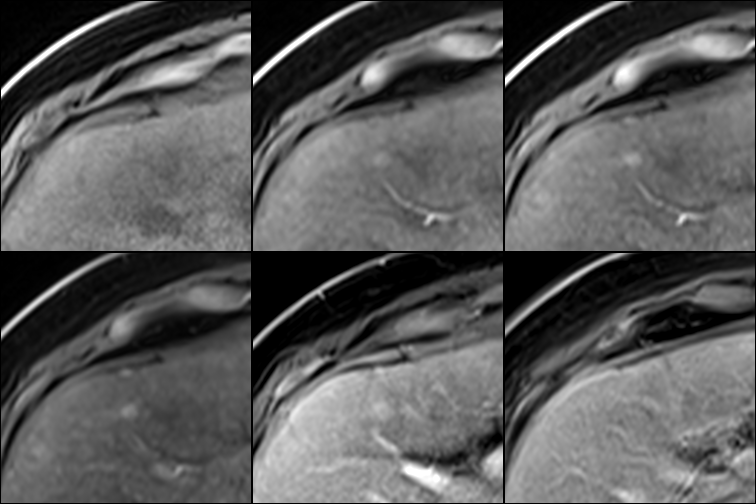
MRI abdomen, liver protocol with extracellular contrast, six enlarged views of one part of the liver in one picture.
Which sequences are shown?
Top row, left to right: pre-contrast T1; arterial phase, first of three in one breath-hold; arterial phase, second of three in one breath-hold. Bottom row: third of three arterial acquisitions; portal venous phase; delayed phase.
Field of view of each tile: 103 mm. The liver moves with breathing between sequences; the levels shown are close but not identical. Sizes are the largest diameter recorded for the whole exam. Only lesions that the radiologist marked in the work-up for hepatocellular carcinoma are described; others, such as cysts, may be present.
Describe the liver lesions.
There is a lesion of 9 mm in segment VIII. It shows arterial phase hyperenhancement. It shows no washout in the portal venous phase and shows no capsule. It is not visible on pre-contrast T1 or in the delayed phase.
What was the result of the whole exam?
9 mm lesion in segment VIII. Major LI-RADS features recorded: arterial phase hyperenhancement. LI-RADS LR-4. The major features alone give LR-3; ancillary features allow a step up to LR-4. Recorded as a presumed dysplastic nodule; not diagnosed as HCC.